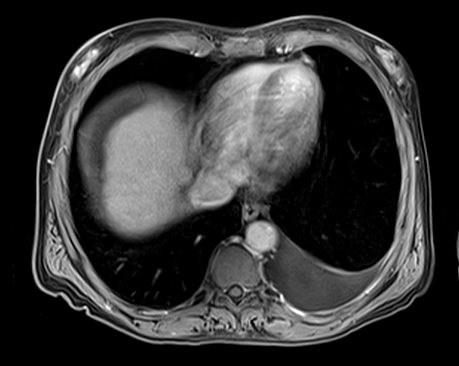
Liver MRI, axial image.
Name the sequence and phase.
T1 fat-sat after contrast, delayed phase.
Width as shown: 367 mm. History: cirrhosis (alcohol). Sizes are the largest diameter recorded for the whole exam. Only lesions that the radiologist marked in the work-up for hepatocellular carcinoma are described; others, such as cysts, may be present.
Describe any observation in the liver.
A 16 mm segment 8 lesion is seen. It is darker than the liver in the delayed phase (washout). The radiologist also recorded an enhancing capsule in the delayed phase.
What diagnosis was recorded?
On the whole exam it was read as LI-RADS category LR-5 (definitely HCC). HCC by imaging criteria.